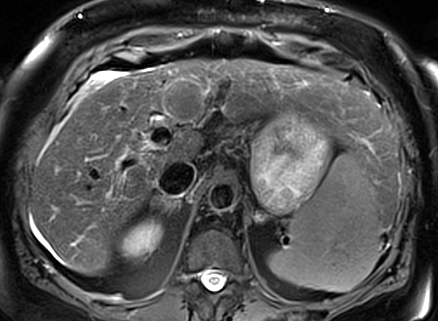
MRI abdomen, liver protocol with gadolinium, six matched axial images.
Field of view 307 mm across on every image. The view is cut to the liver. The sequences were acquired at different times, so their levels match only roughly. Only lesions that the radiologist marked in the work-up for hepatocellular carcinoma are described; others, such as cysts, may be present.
Image 1 of 6: T2 fat-sat. A 44 mm observation in segment IV can be seen on T2.
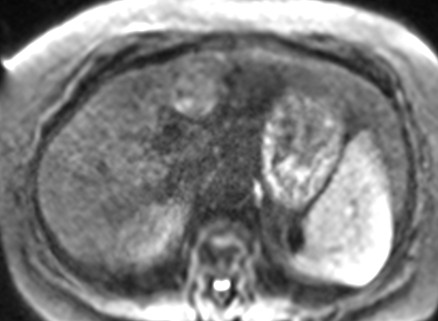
Image 2 of 6: DWI at high b-value, b800. The observation is hyperintense on high b-value diffusion.
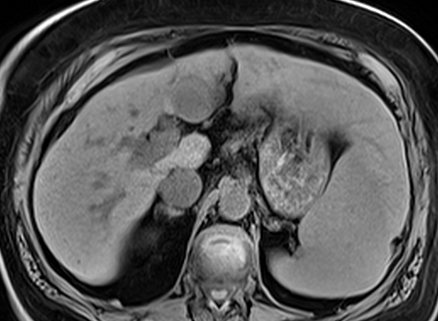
Image 3 of 6: Pre-contrast T1 with fat suppression. The observation is hypointense on pre-contrast T1.
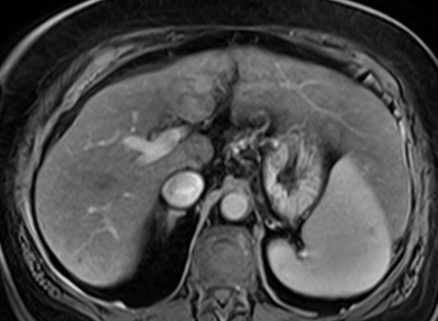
Image 4 of 6: Fat-suppressed T1, arterial phase. The observation shows arterial phase hyperenhancement.
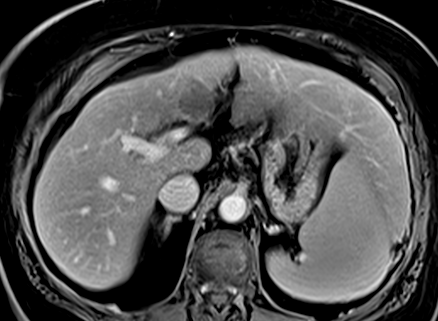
Image 5 of 6: Fat-suppressed T1, portal venous phase. The observation washes out in the portal venous phase.
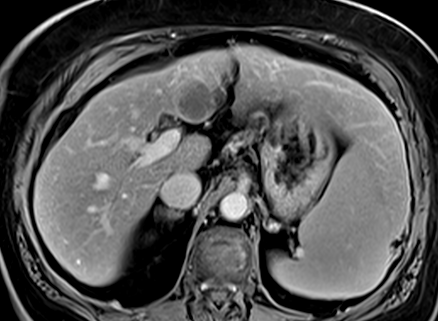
Image 6 of 6: T1 fat-sat after contrast, delayed phase. The observation is darker than the liver in the delayed phase (washout).
An enhancing capsule was recorded for this lesion. Major LI-RADS features recorded: arterial phase hyperenhancement, washout and an enhancing capsule. Also recorded: fat in the lesion. LR-5, definitely HCC. HCC by imaging criteria.